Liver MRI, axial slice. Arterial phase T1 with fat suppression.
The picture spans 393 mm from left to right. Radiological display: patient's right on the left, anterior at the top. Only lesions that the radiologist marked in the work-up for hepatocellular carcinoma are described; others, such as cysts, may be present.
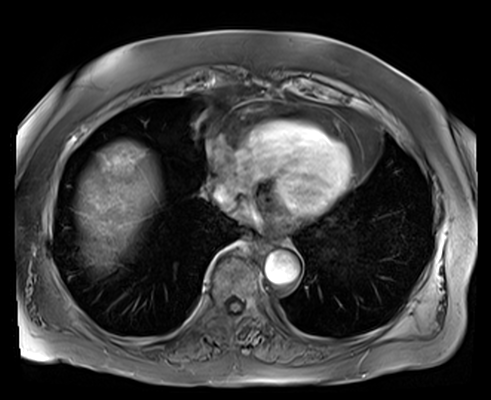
Description: 57 mm segment 8 lesion. It is hyperenhancing in the arterial phase. It is cut away from its widest part here.
Summary: With all sequences, the radiologist's category is LI-RADS LR-5. HCC by imaging criteria.